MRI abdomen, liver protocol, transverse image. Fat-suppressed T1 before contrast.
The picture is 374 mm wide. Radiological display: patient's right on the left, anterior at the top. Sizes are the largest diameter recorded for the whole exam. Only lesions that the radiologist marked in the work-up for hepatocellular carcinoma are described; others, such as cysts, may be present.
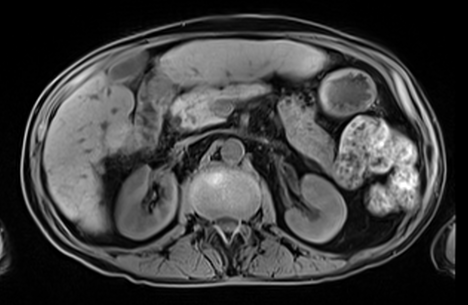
Findings: There is a 2.6 cm segment 3 observation. It is hypointense on pre-contrast T1. This slice passes off its center. A 1.2 cm segment 3 observation is seen. It is about isointense to the liver on pre-contrast T1.
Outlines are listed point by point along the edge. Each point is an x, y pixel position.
Outline of the 26 mm observation in segment 3: (156, 75) (164, 75) (171, 79) (168, 95) (162, 100) (155, 99) (149, 95) (146, 90) (148, 81). The outline of the 12 mm observation in segment 3 runs through (167, 61) (169, 61) (169, 67) (166, 71) (163, 71) (161, 69) (161, 64).
Conclusion: Whole exam. The 26 mm observation in segment 3: LR-5, biopsy-proven HCC. The 12 mm observation in segment 3: LR-4, presumed dysplastic nodule.